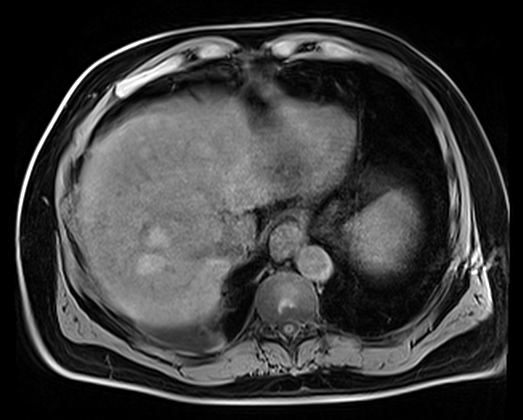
Liver MRI, transverse image.
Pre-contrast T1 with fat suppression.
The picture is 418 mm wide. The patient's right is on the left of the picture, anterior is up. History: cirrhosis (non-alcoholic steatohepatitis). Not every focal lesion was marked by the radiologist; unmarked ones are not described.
FINDINGS: 2.6 cm lesion in segment 8. It is hyperintense on pre-contrast T1. It is cut away from its widest part here.
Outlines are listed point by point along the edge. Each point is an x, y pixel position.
Outline of the lesion: 156,228 161,228 166,234 165,246 150,246 146,244 146,238 148,234.
Conclusion: Reading of the full exam: LR-3, intermediate probability of malignancy. Recorded as a presumed dysplastic nodule; not diagnosed as HCC.